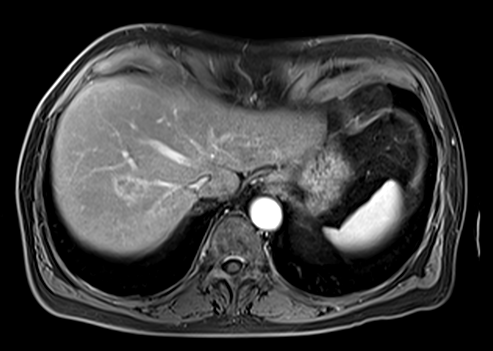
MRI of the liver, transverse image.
Portal venous phase T1 with fat suppression.
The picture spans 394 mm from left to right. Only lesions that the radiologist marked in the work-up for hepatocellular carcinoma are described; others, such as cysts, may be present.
- Findings: Observation of 30 mm in segment 7. It is about isointense to the liver in the portal venous phase and is bordered by an enhancing capsule. The radiologist also recorded washout in the portal venous phase, which is at most subtle on this image.
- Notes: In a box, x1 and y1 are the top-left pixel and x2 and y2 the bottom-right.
- Position: Position of the observation: x1=116 y1=180 x2=148 y2=203.